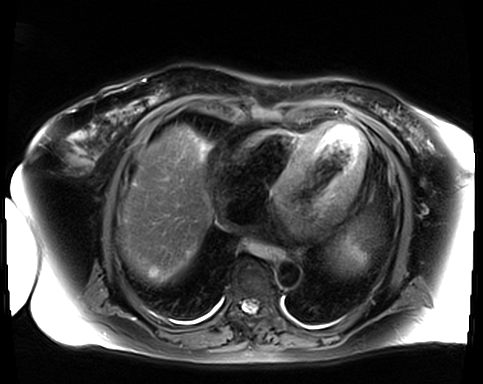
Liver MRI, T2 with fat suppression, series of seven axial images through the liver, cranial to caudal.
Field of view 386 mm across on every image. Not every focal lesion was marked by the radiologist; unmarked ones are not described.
Image 1 of 7: A 1.2 cm segment 7 observation has high signal on T2.
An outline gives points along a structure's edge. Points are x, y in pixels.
Outline of the observation in segment 7: (150, 266) (155, 266) (157, 268) (157, 274) (153, 278) (149, 277).
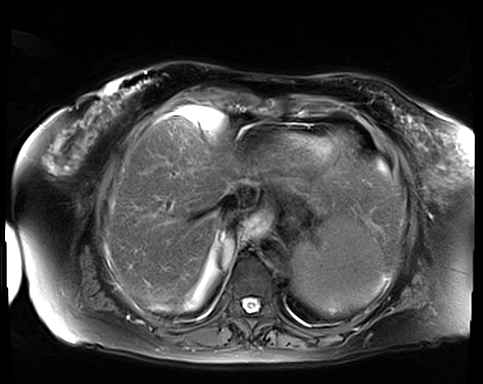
Image 2 of 7
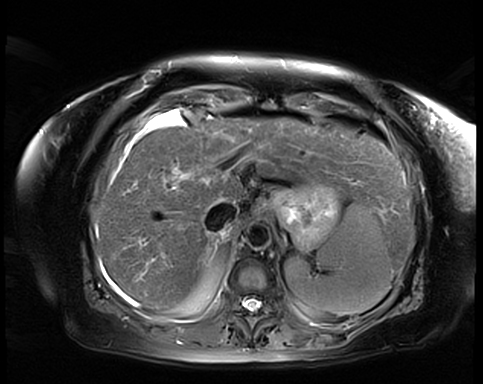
Image 3 of 7
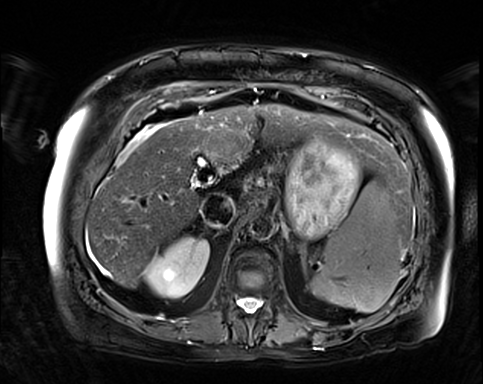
Image 4 of 7: A 4.4 cm segment 4 observation is about isointense to the liver on T2. Outline of the observation in segment 4: (224, 127) (241, 130) (247, 133) (251, 140) (251, 148) (248, 152) (234, 160) (214, 161) (208, 155) (205, 146) (205, 140) (213, 132).
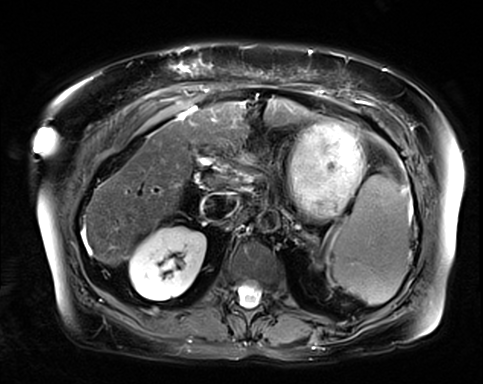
Image 5 of 7
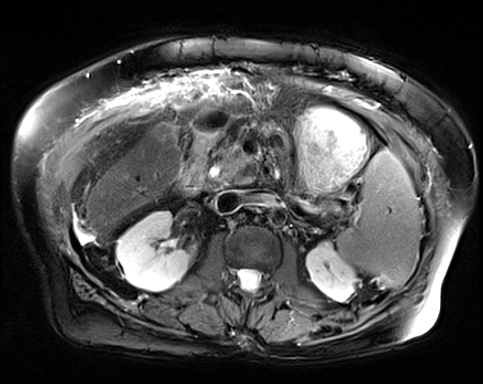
Image 6 of 7
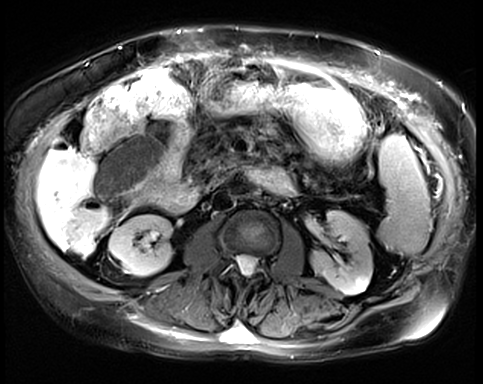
Image 7 of 7
Two lesions marked on this exam: observation of 4.4 cm in segment 4, LR-5, HCC by imaging; observation of 1.2 cm in segment 7, LR-4, presumed dysplastic nodule. Recorded pattern: single tumor; Barcelona criteria: early stage. The liver is cirrhotic. Background liver as recorded for the exam: moderate cirrhotic distortion and varices as a sign of portal hypertension.